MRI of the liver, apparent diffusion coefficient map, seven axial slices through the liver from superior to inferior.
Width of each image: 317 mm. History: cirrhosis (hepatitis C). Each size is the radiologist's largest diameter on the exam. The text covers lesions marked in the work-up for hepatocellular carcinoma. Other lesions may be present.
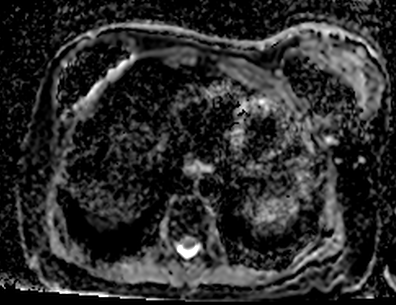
Image 1
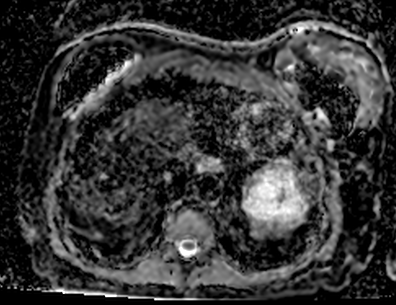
Image 2
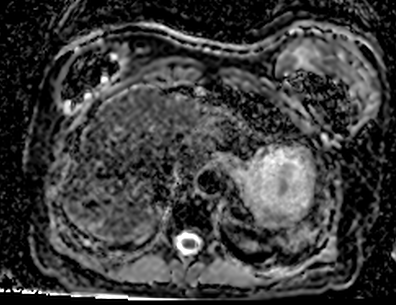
Image 3
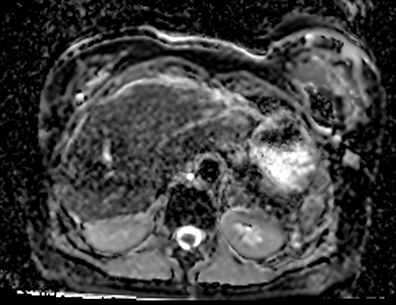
Image 4
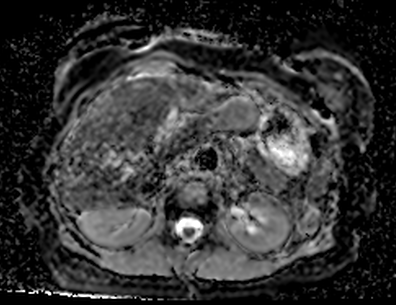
Image 5: A 32 mm lesion in the liver can be seen on the ADC map.
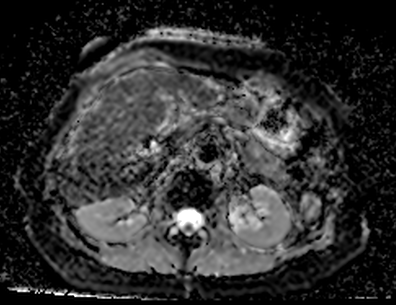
Image 6
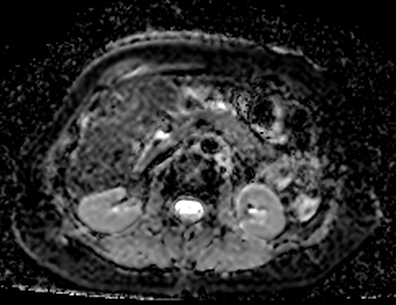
Image 7
One lesion marked on this exam: lesion of 32 mm in the liver, LR-5, biopsy-proven HCC. Single tumor, early stage by the Barcelona criteria. The radiologist recorded mild cirrhotic distortion.